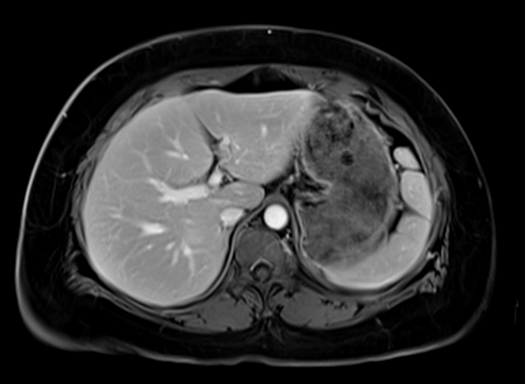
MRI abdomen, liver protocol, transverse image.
Delayed phase T1 with fat suppression.
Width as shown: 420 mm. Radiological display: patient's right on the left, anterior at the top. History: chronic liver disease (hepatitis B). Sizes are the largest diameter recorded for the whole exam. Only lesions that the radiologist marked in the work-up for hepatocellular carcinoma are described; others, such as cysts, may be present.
There is a 21 mm nodule in segment 7. It has nearly the same signal as the liver in the delayed phase and shows no capsule. This slice passes off its center. The radiologist also recorded washout in the delayed phase, which is at most subtle on this image. With all sequences, the radiologist's category is LI-RADS category LR-5 (definitely HCC). Biopsy showed well differentiated hepatocellular carcinoma.